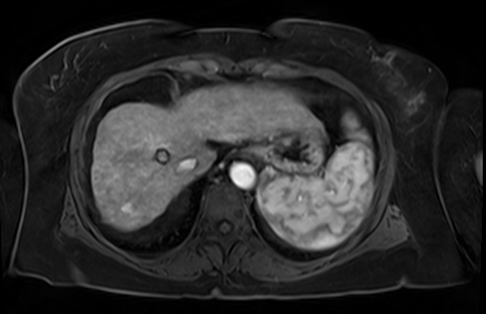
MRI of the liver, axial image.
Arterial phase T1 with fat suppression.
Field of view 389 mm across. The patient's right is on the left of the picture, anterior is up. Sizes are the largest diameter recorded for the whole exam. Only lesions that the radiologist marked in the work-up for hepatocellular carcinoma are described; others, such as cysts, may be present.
Lesion of 1.1 cm in segment 8. It is hyperenhancing in the arterial phase.
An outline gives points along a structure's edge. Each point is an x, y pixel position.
The outline of the lesion runs through 128,203 131,203 130,211 123,211 121,207. Reading of the full exam: LR-3, intermediate probability of malignancy. Recorded as a presumed dysplastic nodule; not diagnosed as HCC.